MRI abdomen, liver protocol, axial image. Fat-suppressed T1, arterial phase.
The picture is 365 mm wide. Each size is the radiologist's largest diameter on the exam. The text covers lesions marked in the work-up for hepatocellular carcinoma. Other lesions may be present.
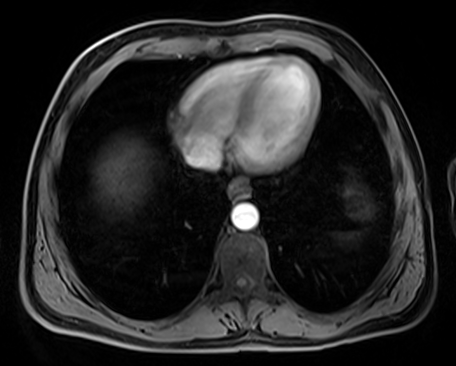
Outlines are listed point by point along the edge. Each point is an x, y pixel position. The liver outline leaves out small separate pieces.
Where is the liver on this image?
The liver's border passes through 121,130 139,133 142,135 155,156 158,164 159,175 155,185 145,194 142,200 132,211 121,218 114,219 109,218 106,215 98,201 93,177 93,158 95,152 102,143.